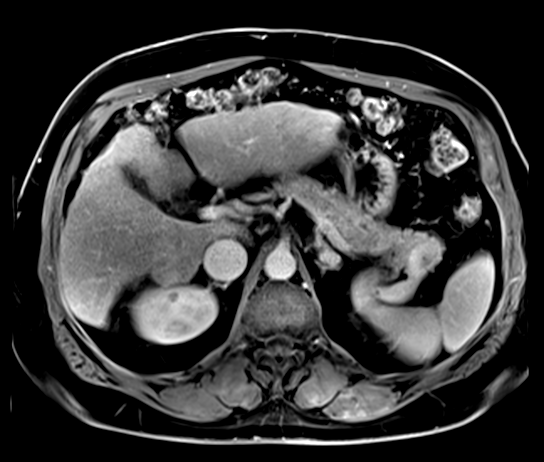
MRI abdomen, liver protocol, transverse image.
Delayed phase T1 with fat suppression.
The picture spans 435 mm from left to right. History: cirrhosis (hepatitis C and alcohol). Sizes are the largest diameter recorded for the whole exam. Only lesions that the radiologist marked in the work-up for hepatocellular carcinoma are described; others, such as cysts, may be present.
FINDINGS: This image shows a 32 mm lesion in segment 6. It is about isointense to the liver in the delayed phase. This slice passes off its center. The radiologist also recorded an enhancing capsule in the delayed phase. Washout in the delayed phase was recorded for this lesion and is subtle at most on this image.
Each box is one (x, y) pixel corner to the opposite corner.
Position of the lesion: (154, 259) to (179, 283).
IMPRESSION: On the whole exam it was read as LI-RADS category LR-5 (definitely HCC). HCC by imaging criteria.